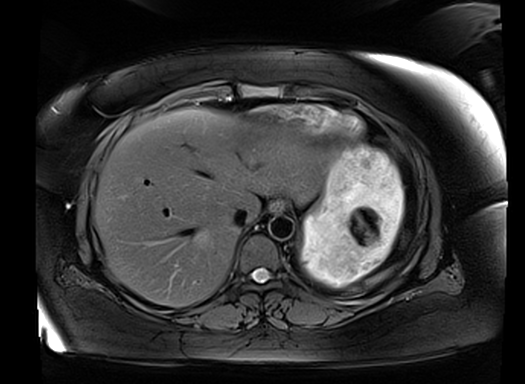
MRI abdomen, liver protocol, axial image.
Fat-suppressed T2.
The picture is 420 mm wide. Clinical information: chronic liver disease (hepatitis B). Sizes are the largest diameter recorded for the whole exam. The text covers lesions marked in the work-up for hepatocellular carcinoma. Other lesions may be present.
Findings: This image shows a lesion of 21 mm in segment 7. It is mildly hyperintense on T2.
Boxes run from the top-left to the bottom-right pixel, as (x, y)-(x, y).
Position of the lesion: (193, 229)-(208, 248).
Conclusion: With all sequences, the radiologist's category is LI-RADS category LR-5 (definitely HCC). Biopsy: well differentiated hepatocellular carcinoma.